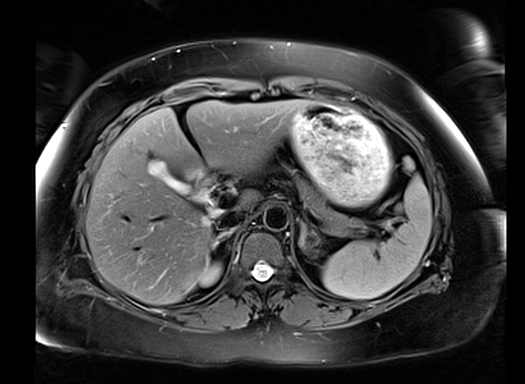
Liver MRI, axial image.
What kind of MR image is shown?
T2 fat-sat.
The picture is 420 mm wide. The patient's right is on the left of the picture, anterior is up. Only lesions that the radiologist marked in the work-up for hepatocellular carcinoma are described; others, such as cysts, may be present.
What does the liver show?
There is a nodule of 1.4 cm in segment 5. It is brighter than the liver on T2. This slice passes off its center.
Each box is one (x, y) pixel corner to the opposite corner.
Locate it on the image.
Position of the nodule: (202, 217) to (210, 225).
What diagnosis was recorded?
With all sequences, the radiologist's category is LI-RADS LR-2. Recorded as a hemangioma.